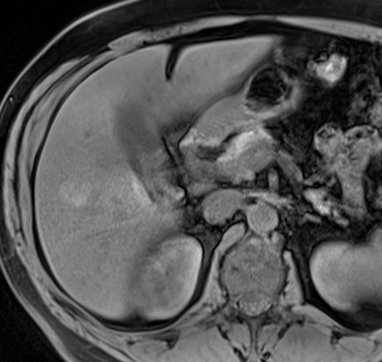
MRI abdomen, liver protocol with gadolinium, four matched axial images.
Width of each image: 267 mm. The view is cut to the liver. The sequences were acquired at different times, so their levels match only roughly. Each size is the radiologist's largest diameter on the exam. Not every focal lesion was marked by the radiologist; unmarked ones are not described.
(1/4) Fat-suppressed T1 before contrast. A nodule of 24 mm in segment 5 is mildly hyperintense on pre-contrast T1.
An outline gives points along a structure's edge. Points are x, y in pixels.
The outline of the nodule runs through (70, 178) (83, 178) (86, 182) (90, 193) (83, 206) (64, 205) (61, 202) (58, 192) (62, 183).
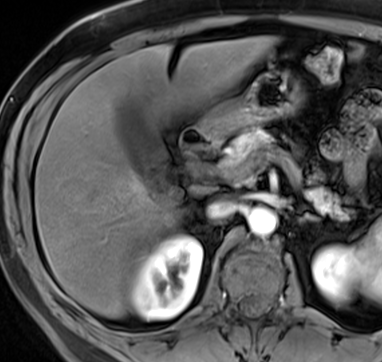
(2/4) Arterial phase T1 with fat suppression. The nodule has no correlate in the arterial phase.
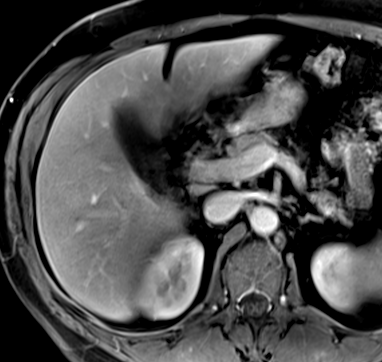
(3/4) Portal venous phase T1 with fat suppression. The nodule cannot be told from the liver in the portal venous phase.
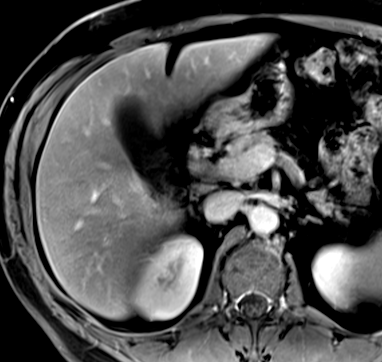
(4/4) T1 fat-sat after contrast, delayed phase. The nodule is not visible in the delayed phase.
IMPRESSION: 24 mm segment 5 nodule. LR-3 (intermediate probability of malignancy). Recorded as a presumed dysplastic nodule; not diagnosed as HCC.